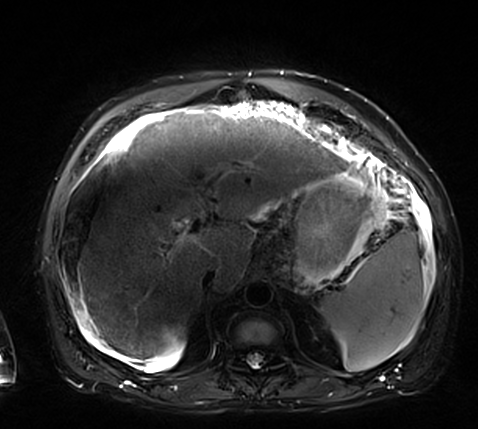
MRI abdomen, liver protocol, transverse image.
T2 with fat suppression.
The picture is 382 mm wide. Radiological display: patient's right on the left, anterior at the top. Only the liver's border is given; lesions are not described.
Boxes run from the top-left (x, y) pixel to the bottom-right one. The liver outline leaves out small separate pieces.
Bounding box of the liver: (84, 116) to (339, 352).